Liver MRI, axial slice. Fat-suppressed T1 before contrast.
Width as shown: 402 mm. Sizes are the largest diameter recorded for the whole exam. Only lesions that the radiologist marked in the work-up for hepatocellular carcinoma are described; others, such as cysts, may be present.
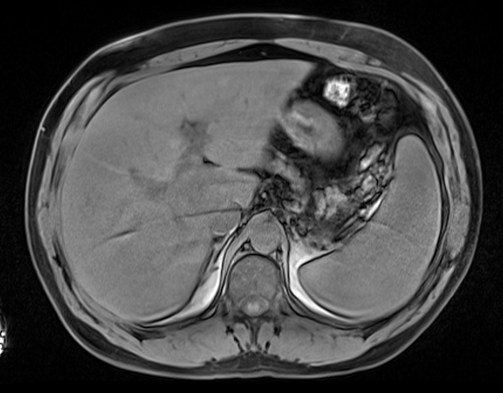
FINDINGS: 70 mm lesion in segment 1. It has nearly the same signal as the liver on pre-contrast T1.
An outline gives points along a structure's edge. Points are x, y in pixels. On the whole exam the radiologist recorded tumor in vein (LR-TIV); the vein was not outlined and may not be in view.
Outline of the lesion: (198, 167) (251, 177) (253, 184) (244, 188) (241, 199) (230, 199) (223, 210) (203, 208) (178, 212) (169, 204) (168, 189) (179, 175).
Impression: Recorded diagnosis: HCC.